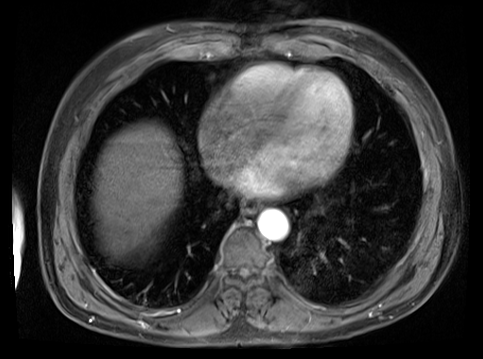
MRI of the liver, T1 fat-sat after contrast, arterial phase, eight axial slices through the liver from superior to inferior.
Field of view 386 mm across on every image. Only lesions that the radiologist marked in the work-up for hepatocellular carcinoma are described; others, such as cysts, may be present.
Image 1 of 8
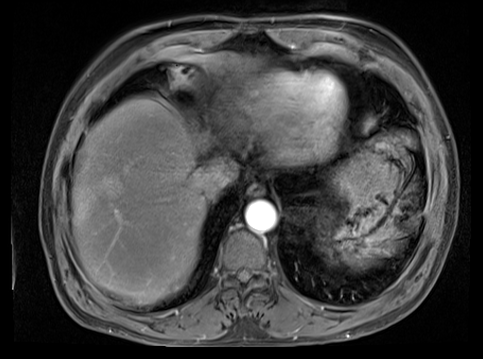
Image 2 of 8
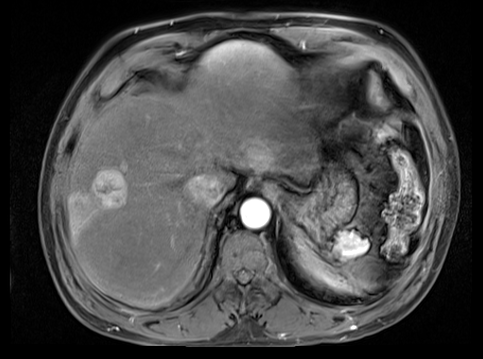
Image 3 of 8: A 21 mm lesion in segment 8 is hyperenhancing in the arterial phase. A lesion of 37 mm in segment 8 is hyperenhancing in the arterial phase.
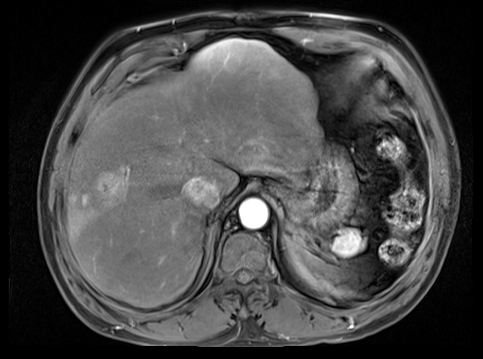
Image 4 of 8: The 21 mm lesion in segment 8 is seen again. The 37 mm lesion in segment 8 is seen again.
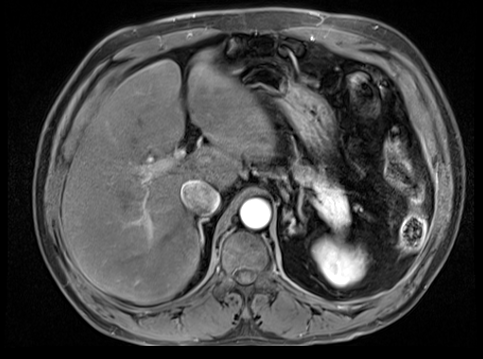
Image 5 of 8
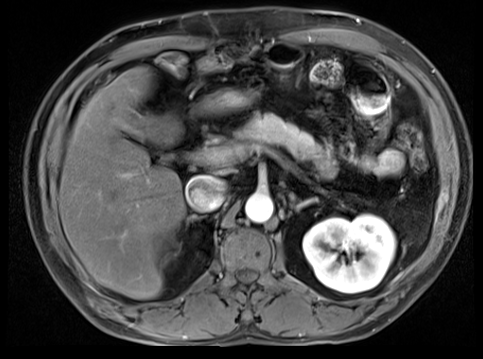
Image 6 of 8
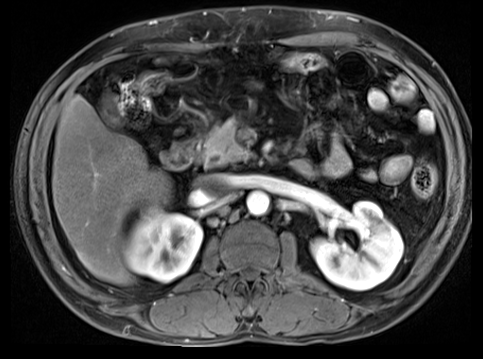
Image 7 of 8
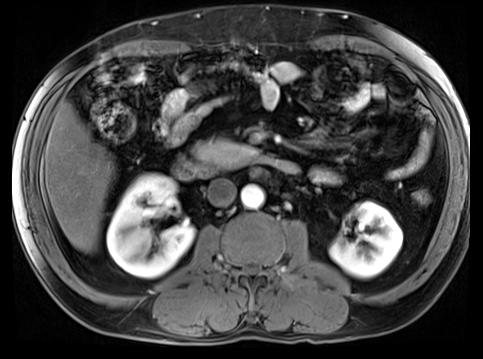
Image 8 of 8
- Impression: Marked on the whole exam (two): lesion of 21 mm in segment 8, LR-5, HCC by imaging; 37 mm segment 8 lesion, LR-5, biopsy-proven HCC. Multiple tumors, beyond early stage by the Barcelona criteria. Known cirrhosis. The radiologist recorded moderate cirrhotic distortion.